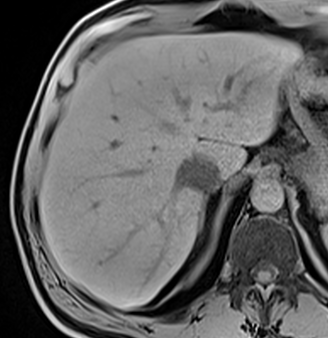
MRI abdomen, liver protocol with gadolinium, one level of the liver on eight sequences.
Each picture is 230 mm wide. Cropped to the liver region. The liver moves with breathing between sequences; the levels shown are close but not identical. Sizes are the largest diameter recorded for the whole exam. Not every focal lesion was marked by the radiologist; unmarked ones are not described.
1. Unenhanced T1 fat-sat.
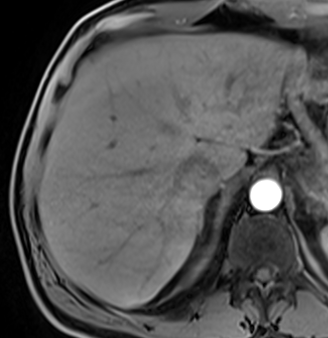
2. Arterial phase, first of three in one breath-hold.
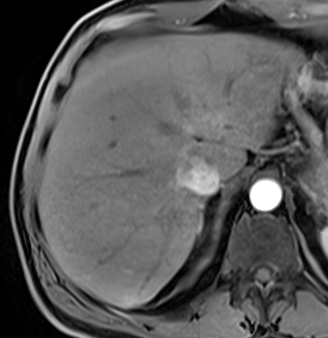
3. Second of three arterial acquisitions.
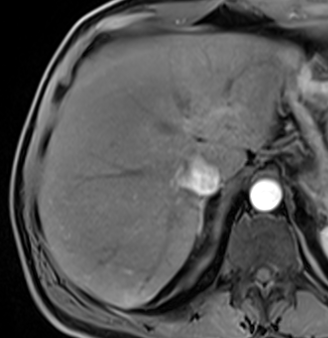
4. Third of three arterial acquisitions.
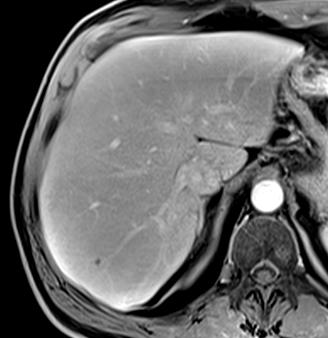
5. T1 fat-sat after contrast, portal venous phase.
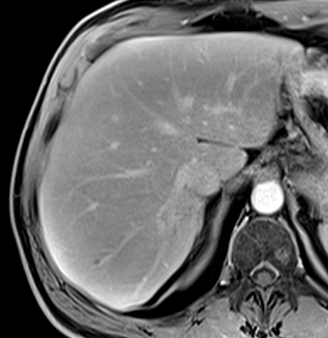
6. Fat-suppressed T1, delayed phase.
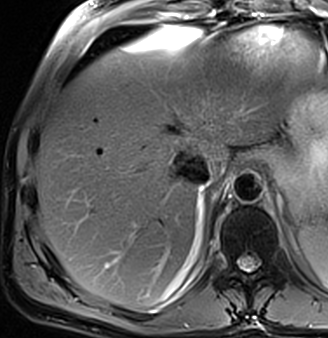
7. Fat-suppressed T2.
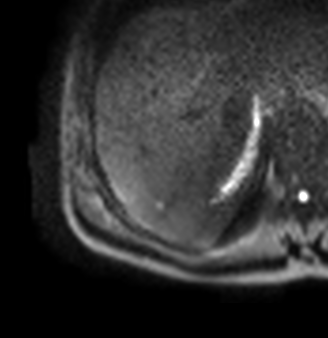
8. DWI at high b-value (b = 800 s/mm²).
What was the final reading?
No hepatocellular carcinoma was diagnosed in this patient. No cirrhosis was recorded.